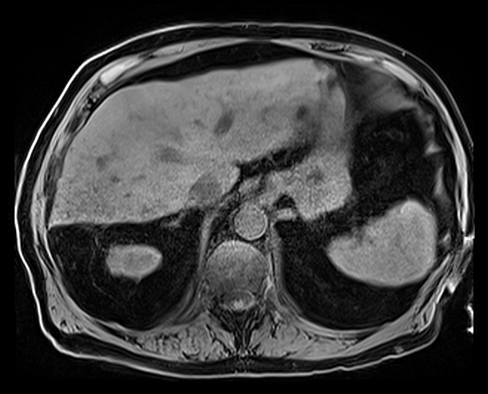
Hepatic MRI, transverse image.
Pre-contrast T1 with fat suppression.
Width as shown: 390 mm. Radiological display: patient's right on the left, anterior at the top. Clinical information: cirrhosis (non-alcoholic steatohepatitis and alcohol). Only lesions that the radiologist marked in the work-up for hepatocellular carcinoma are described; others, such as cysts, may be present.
Impression: No HCC was found on this exam.